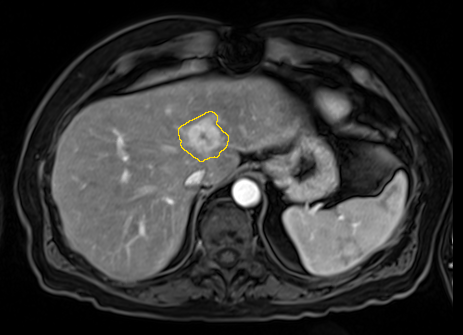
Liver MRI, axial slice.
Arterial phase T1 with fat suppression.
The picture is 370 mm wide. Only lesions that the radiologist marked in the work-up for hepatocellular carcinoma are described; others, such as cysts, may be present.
This image shows a lesion in segments II and IV. It enhances more than the liver in the arterial phase.
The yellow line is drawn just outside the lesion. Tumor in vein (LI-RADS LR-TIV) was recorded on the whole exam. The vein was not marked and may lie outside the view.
Biopsy showed well differentiated hepatocellular carcinoma.